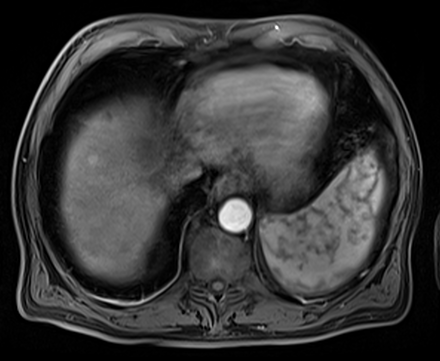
MRI abdomen, liver protocol, arterial phase T1 with fat suppression, seven axial slices through the liver from superior to inferior.
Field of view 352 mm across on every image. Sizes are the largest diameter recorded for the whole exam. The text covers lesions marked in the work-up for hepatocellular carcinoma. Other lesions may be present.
Image 1: An observation of 9 mm in segment 8 shows arterial phase hyperenhancement.
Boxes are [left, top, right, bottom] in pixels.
Position of the observation in segment 8: [89, 154, 98, 163].
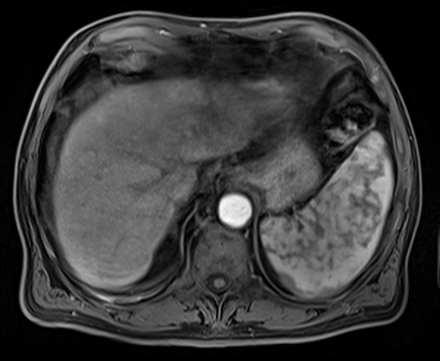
Image 2
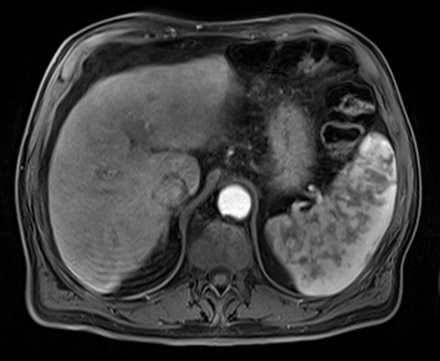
Image 3
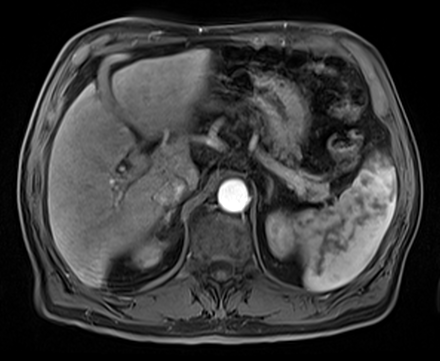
Image 4
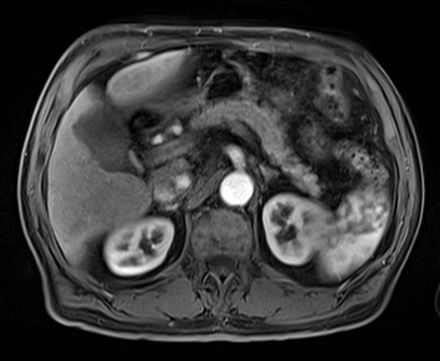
Image 5
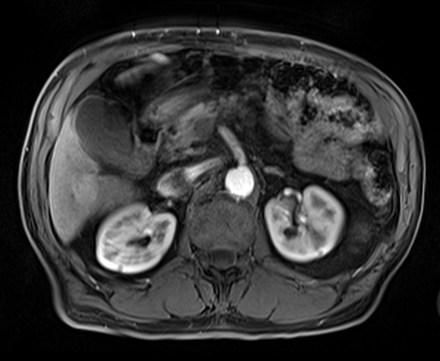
Image 6: An observation of 30 mm in segment 5 is brighter than the liver in the arterial phase. The observation in segment 5 lies within [72, 172, 98, 206].
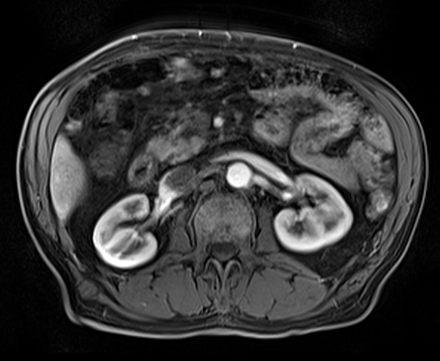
Image 7
Two lesions marked on this exam: 9 mm observation in segment 8, LR-4, presumed dysplastic nodule; observation of 30 mm in segment 5, LR-5, HCC by imaging. Recorded pattern: multiple tumors; Barcelona criteria: early stage. Background: cirrhosis. The radiologist recorded extensive cirrhotic distortion and varices as a sign of portal hypertension.